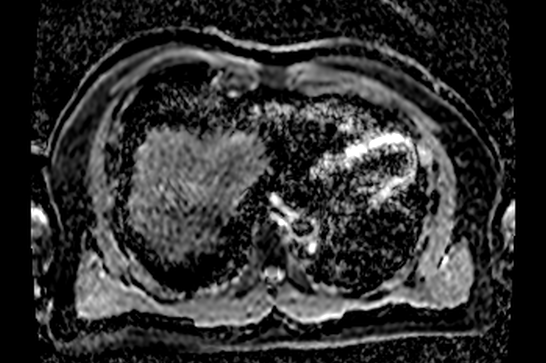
MRI abdomen, liver protocol, axial image.
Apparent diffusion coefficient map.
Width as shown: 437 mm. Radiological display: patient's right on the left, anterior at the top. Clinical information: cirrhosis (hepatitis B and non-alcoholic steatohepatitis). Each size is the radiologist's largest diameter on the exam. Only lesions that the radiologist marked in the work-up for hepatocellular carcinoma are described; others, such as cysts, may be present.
No hepatocellular carcinoma was diagnosed in this patient.